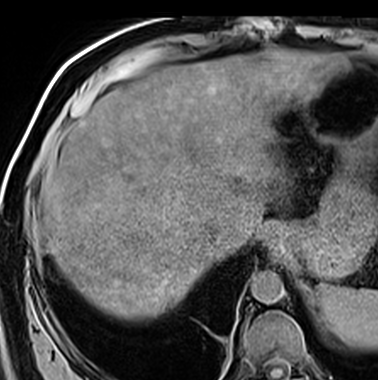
MRI of the liver with extracellular contrast, one level of the liver on six sequences.
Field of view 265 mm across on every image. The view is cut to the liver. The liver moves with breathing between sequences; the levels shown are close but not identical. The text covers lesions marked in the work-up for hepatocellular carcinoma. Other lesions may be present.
Image 1 of 6: Pre-contrast T1 with fat suppression.
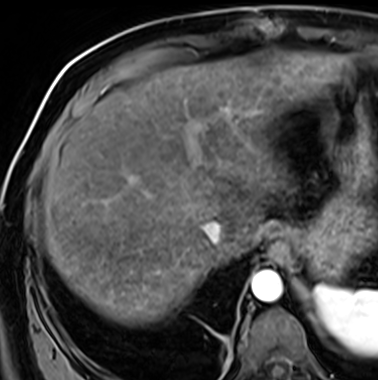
Image 2 of 6: Arterial phase T1 with fat suppression.
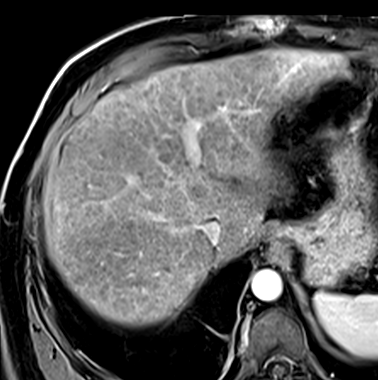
Image 3 of 6: T1 fat-sat after contrast, portal venous phase.
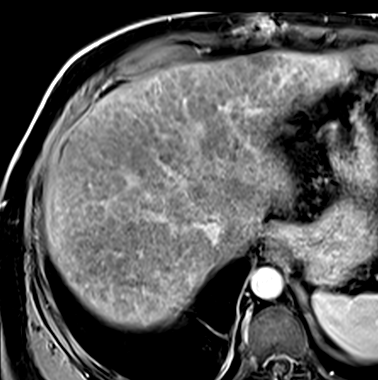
Image 4 of 6: Delayed phase T1 with fat suppression.
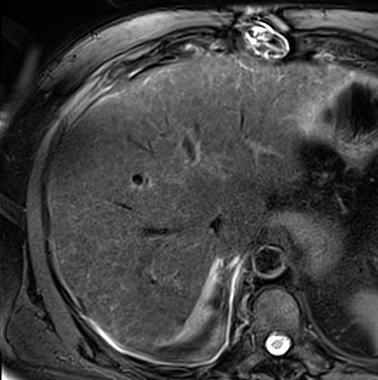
Image 5 of 6: T2 with fat suppression.
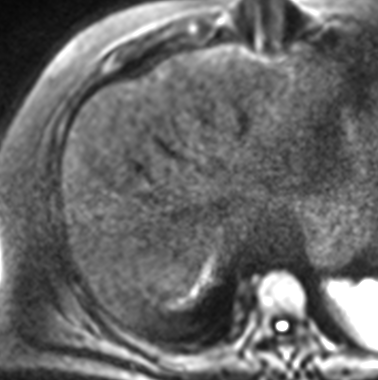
Image 6 of 6: DWI at high b-value (b = 800).
IMPRESSION: No HCC was found on this exam. Known cirrhosis.